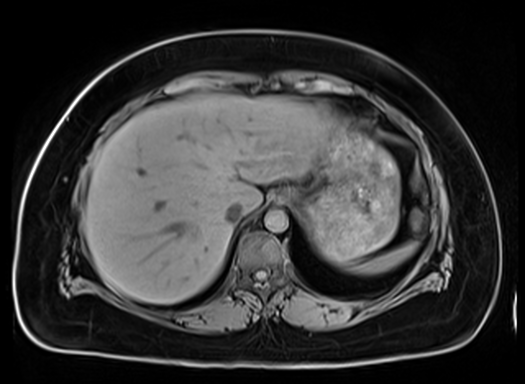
MRI of the liver, transverse image.
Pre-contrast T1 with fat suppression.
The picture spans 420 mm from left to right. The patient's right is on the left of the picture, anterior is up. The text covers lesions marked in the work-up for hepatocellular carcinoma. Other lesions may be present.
This image shows a 2.1 cm segment VII nodule. It is darker than the liver on pre-contrast T1. This slice passes off its center. With all sequences, the radiologist's category is LI-RADS LR-5. Tissue diagnosis: well differentiated HCC.